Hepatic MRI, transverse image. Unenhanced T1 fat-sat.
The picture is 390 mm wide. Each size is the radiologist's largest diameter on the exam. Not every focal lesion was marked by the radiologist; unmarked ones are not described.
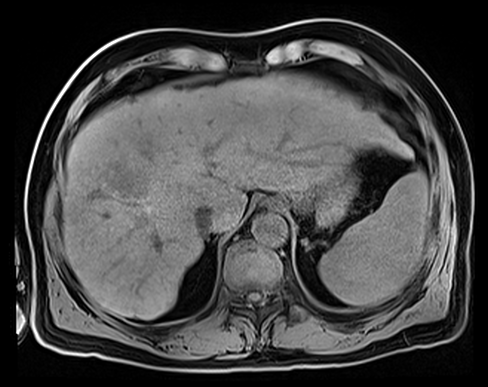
Reading: 7.0 cm lesion in segment VIII. It is darker than the liver on pre-contrast T1. This slice passes off its center.
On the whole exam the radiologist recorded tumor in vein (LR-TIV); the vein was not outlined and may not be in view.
Summary: Recorded as hepatocellular carcinoma.